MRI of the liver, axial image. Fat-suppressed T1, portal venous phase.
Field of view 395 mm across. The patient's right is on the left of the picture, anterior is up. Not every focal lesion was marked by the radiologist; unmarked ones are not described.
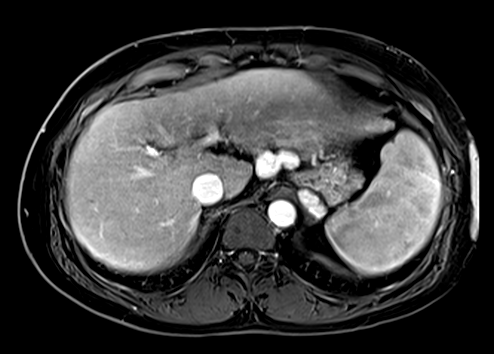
- Findings: Observation of 37 mm in segment II. It is about isointense to the liver in the portal venous phase and has no enhancing capsule. It is cut away from its widest part here. Washout in the portal venous phase was recorded for this lesion and is subtle at most on this image.
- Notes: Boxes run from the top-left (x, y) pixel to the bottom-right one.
- Position: The observation lies within (300, 130) to (324, 153).